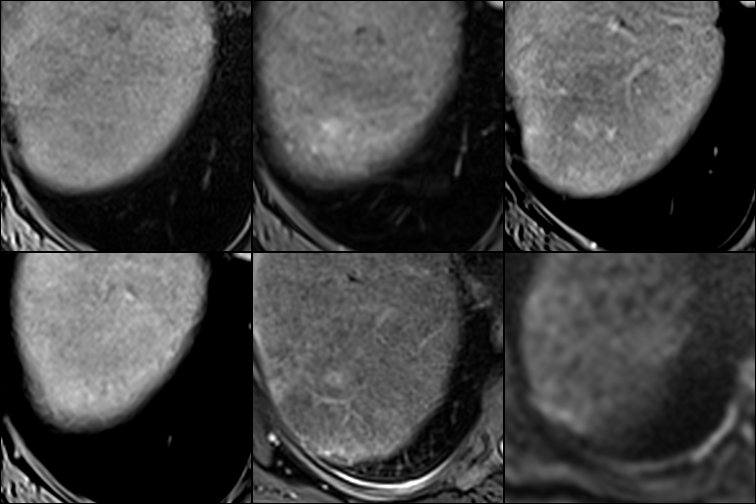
MRI abdomen, liver protocol with gadolinium, six enlarged views of one part of the liver in one picture.
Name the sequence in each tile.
Top row, left to right: pre-contrast T1; arterial phase; portal venous phase. Bottom row: delayed phase; fat-suppressed T2; high-b DWI.
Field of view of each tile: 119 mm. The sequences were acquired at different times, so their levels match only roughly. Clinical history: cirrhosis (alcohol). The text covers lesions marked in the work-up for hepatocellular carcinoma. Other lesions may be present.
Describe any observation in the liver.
There is a 1.3 cm segment 7 observation. It is hypointense on pre-contrast T1. It is hyperenhancing in the arterial phase. It does not wash out in the portal venous phase and shows no capsule. It has high signal on T2. It is not visible in the delayed phase or on high b-value diffusion.
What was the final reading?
1.3 cm observation in segment 7. LR-2 (probably benign). Recorded as a hemangioma.